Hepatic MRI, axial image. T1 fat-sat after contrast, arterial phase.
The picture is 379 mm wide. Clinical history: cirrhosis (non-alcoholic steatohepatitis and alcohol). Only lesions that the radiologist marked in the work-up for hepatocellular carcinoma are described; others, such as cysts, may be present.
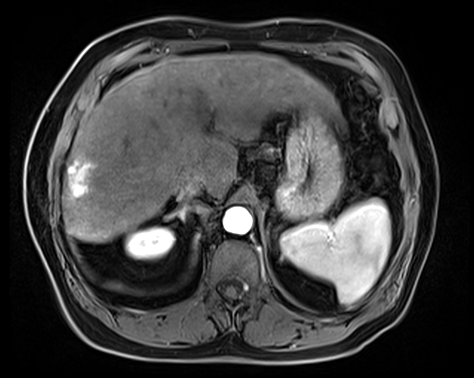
There is a 63 mm mass in segments 5, 6, 7 and 8. It shows arterial phase hyperenhancement. It is cut away from its widest part here.
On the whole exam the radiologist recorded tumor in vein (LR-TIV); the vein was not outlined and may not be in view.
Biopsy: hepatocellular carcinoma.